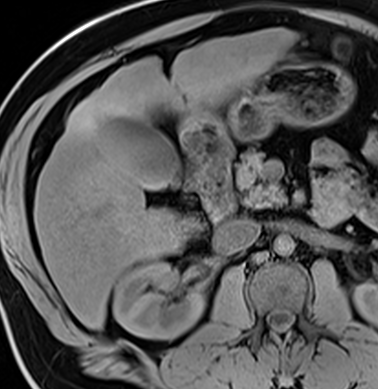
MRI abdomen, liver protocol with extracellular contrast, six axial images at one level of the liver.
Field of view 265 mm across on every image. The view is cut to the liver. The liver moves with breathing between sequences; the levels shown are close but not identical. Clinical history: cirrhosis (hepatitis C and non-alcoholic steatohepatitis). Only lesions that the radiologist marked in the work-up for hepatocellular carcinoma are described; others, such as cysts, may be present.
Image 1 of 6: Fat-suppressed T1 before contrast.
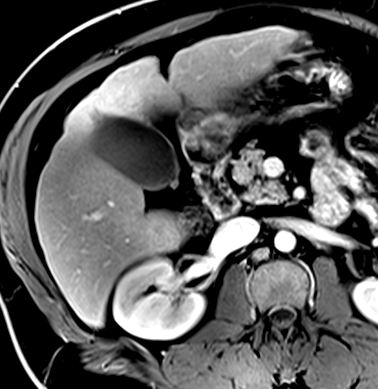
Image 2 of 6: Fat-suppressed T1, portal venous phase.
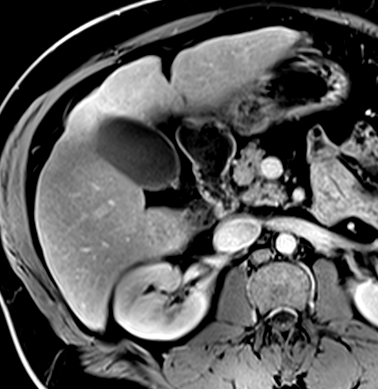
Image 3 of 6: Fat-suppressed T1, delayed phase.
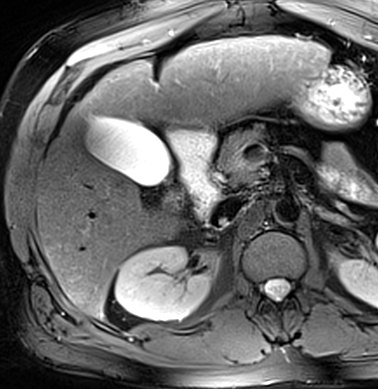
Image 4 of 6: T2 fat-sat.
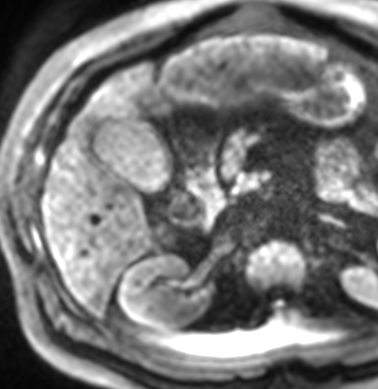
Image 5 of 6: DWI at high b-value (b = 800).
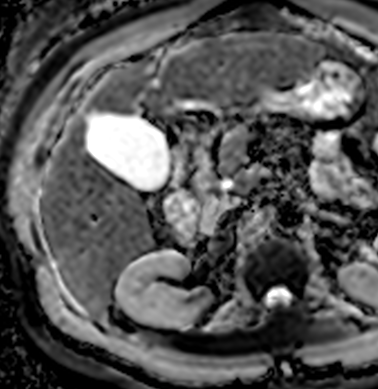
Image 6 of 6: Apparent diffusion coefficient map.
Conclusion: No hepatocellular carcinoma was diagnosed in this patient.